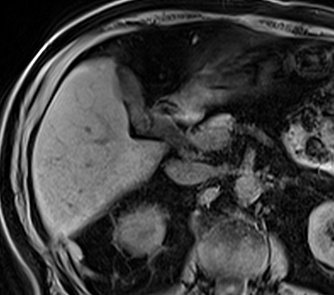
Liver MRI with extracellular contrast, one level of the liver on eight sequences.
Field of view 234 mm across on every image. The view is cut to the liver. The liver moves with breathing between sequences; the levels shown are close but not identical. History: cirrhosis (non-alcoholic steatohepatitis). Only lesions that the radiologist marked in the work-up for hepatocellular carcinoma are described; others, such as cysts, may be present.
Image 1: Unenhanced T1 fat-sat.
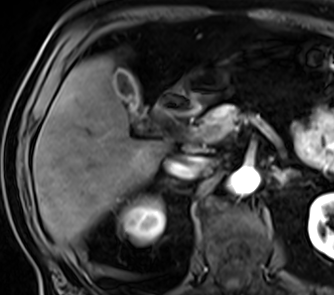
Image 2: First of three arterial acquisitions.
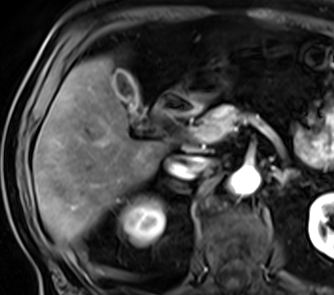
Image 3: Arterial phase, second of three in one breath-hold.
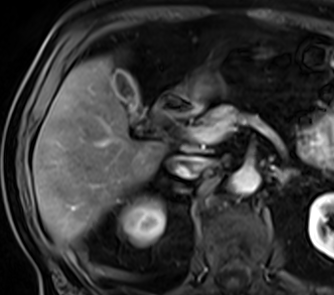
Image 4: Arterial phase, third of three in one breath-hold.
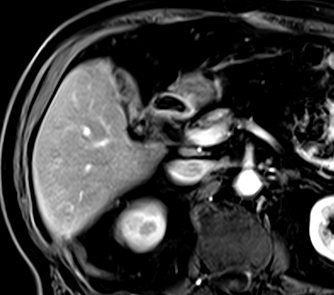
Image 5: Portal venous phase T1 with fat suppression.
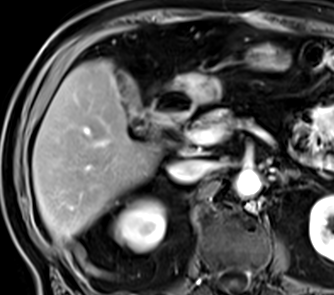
Image 6: Fat-suppressed T1, delayed phase.
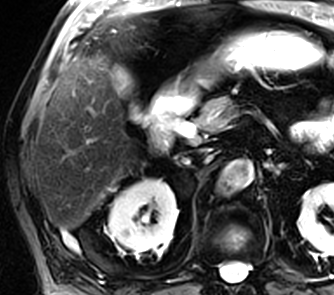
Image 7: T2 with fat suppression.
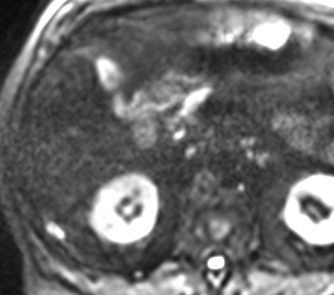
Image 8: DWI at high b-value, b800.
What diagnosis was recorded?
No hepatocellular carcinoma was diagnosed in this patient.